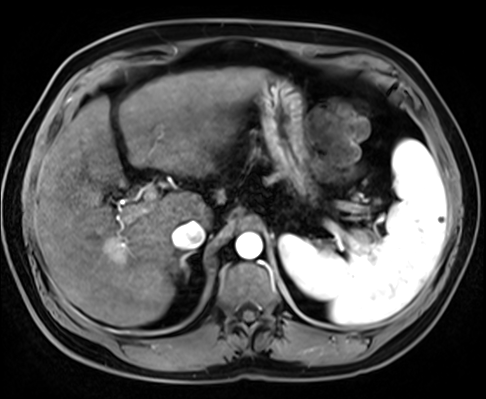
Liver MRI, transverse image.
T1 fat-sat after contrast, arterial phase.
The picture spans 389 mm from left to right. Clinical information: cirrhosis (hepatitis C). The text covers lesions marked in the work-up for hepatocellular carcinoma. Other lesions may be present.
Reading: Nodule of 29 mm in segment VII. It enhances more than the liver in the arterial phase.
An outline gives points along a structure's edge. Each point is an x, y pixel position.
The outline of the nodule runs through 111,238 118,238 121,242 125,252 125,261 116,262 107,253 104,252 103,246 105,242.